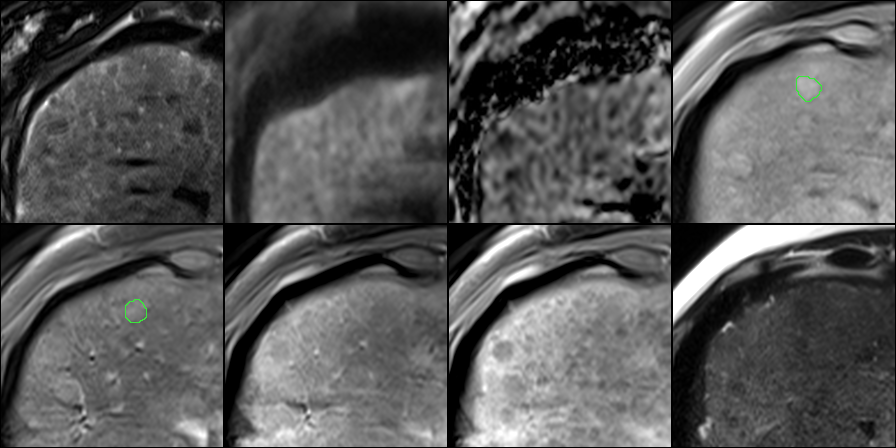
Hepatic MRI with gadolinium, a panel of eight enlarged axial views of the same region.
Top row, left to right: fat-suppressed T2; high-b DWI; ADC map; pre-contrast T1. Bottom row: arterial phase; portal venous phase; delayed phase; T2 HASTE.
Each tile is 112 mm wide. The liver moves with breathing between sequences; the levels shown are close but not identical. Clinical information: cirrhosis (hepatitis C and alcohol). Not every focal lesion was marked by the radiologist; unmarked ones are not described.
Description: There is a 12 mm segment 4 nodule. It is brighter than the liver on pre-contrast T1. It is hyperintense in the arterial phase. It cannot be told from the liver on T2, in the portal venous phase or in the delayed phase.
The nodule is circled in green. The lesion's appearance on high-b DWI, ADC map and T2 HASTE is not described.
Impression: Nodule of 12 mm in segment 4. Major LI-RADS features recorded: arterial phase hyperenhancement. LR-3, intermediate probability of malignancy. Recorded as a presumed dysplastic nodule; not diagnosed as HCC.